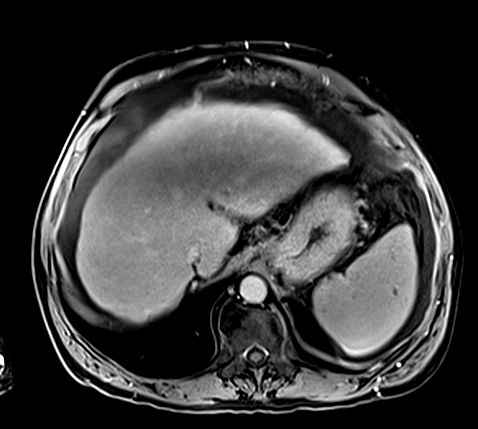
MRI of the liver, axial slice.
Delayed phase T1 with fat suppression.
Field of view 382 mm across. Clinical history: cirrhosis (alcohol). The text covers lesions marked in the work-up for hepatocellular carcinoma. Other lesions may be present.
- Findings: There is a nodule of 15 mm in segment 7. It is about isointense to the liver in the delayed phase. This slice passes off its center. An enhancing capsule in the delayed phase was recorded for this lesion. Washout in the delayed phase was recorded for this lesion and is subtle at most on this image.
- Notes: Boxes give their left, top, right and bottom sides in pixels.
- Position: Bounding box of the nodule: left=132, top=242, right=140, bottom=249.